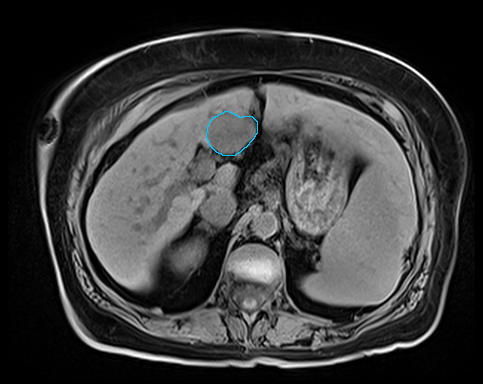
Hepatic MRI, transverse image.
Unenhanced T1 fat-sat.
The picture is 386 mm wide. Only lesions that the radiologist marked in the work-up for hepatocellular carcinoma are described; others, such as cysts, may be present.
Description: A 44 mm mass in segment IV is seen. It has low signal on pre-contrast T1.
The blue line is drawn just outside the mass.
Conclusion: Reading of the full exam: LR-5 (definitely HCC). HCC by imaging criteria.